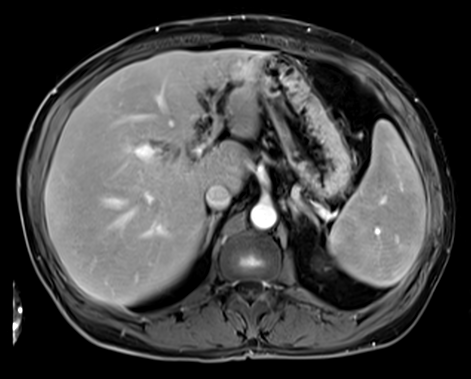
Hepatic MRI, axial slice.
Portal venous phase T1 with fat suppression.
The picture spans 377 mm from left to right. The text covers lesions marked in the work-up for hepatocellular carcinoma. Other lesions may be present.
No hepatocellular carcinoma was diagnosed in this patient. No cirrhosis was recorded.